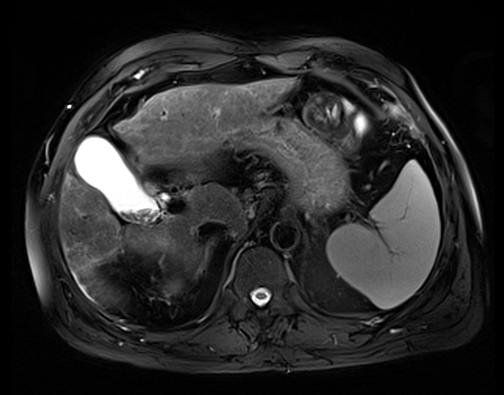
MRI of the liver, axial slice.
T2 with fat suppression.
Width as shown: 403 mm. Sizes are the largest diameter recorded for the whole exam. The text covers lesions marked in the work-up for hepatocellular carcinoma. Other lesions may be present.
IMPRESSION: No hepatocellular carcinoma was diagnosed in this patient. Background: cirrhosis.